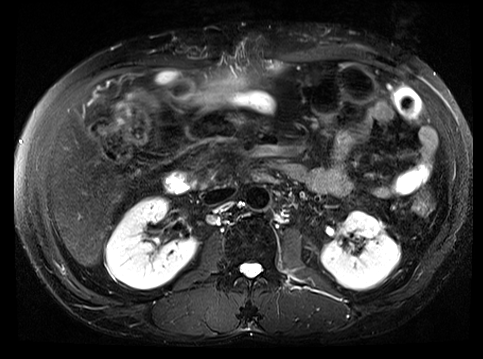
Liver MRI, transverse image.
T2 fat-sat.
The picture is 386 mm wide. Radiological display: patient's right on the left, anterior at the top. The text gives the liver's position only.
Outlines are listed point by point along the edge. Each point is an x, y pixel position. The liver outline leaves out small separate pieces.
The outline of the liver runs through 71,114 73,114 87,140 106,165 116,186 116,196 113,208 107,219 102,243 95,261 82,259 74,252 66,235 64,234 53,200 56,155 61,143 64,127.